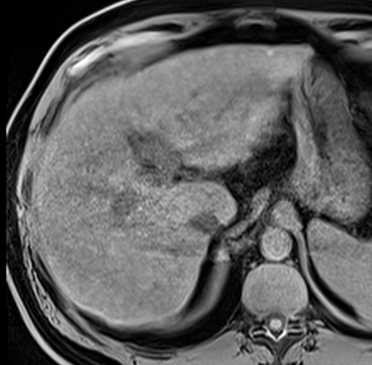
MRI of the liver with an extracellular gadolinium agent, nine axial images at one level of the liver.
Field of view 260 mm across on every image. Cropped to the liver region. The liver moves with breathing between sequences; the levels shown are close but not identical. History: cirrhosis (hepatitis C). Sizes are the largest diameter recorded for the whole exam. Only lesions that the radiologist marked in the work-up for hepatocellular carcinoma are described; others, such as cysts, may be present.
(1/9) Fat-suppressed T1 before contrast. The 29 mm segment 7 nodule cannot be told from the liver on pre-contrast T1.
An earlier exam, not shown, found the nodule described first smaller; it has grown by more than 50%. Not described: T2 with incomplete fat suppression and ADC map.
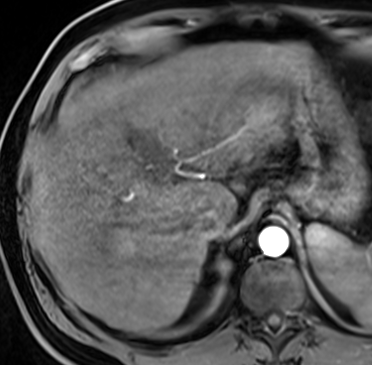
(2/9) Arterial phase, first of three in one breath-hold.
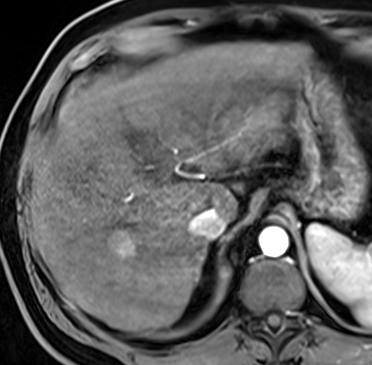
(3/9) Arterial phase, second of three in one breath-hold.
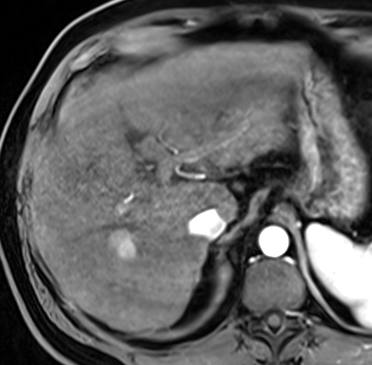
(4/9) Arterial phase, third of three in one breath-hold. The nodule is hyperenhancing in the arterial phase.
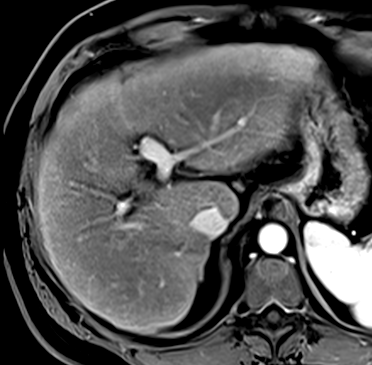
(5/9) T1 fat-sat after contrast, portal venous phase. The nodule is partly darker than the liver in the portal venous phase (subtle washout).
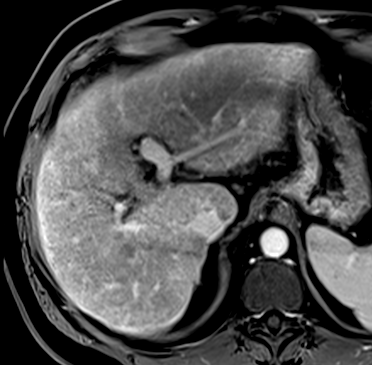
(6/9) Delayed phase T1 with fat suppression. The nodule is darker than the liver in the delayed phase (washout) and has an enhancing capsule.
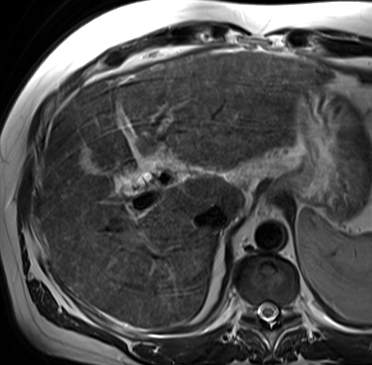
(7/9) T2, fat suppression incomplete.
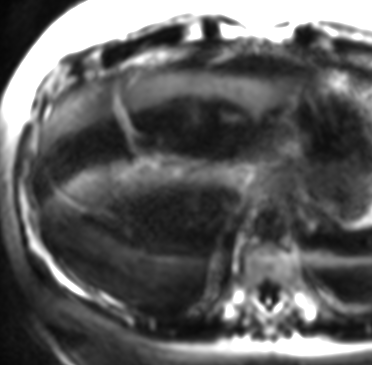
(8/9) DWI at high b-value (b = 600 s/mm²). The nodule has no correlate on high b-value diffusion.
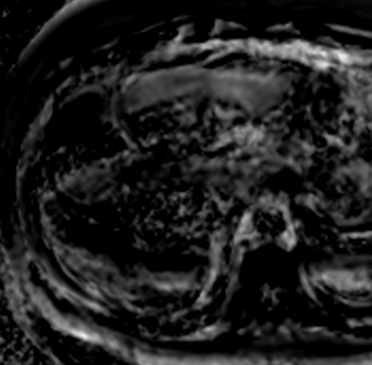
(9/9) ADC map.
Summary: Nodule of 29 mm in segment 7. LR-5 (definitely HCC). Diagnosed as hepatocellular carcinoma on imaging.